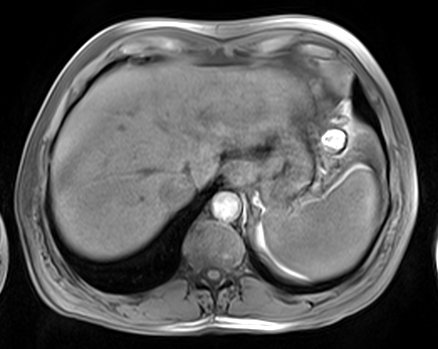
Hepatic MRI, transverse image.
Unenhanced T1 fat-sat.
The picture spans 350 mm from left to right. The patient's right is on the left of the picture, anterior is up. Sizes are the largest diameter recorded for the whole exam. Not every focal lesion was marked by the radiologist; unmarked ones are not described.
Findings: Lesion of 32 mm in segment 7. It has low signal on pre-contrast T1.
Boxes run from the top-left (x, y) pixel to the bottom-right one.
The lesion lies within (159, 178) to (194, 210).